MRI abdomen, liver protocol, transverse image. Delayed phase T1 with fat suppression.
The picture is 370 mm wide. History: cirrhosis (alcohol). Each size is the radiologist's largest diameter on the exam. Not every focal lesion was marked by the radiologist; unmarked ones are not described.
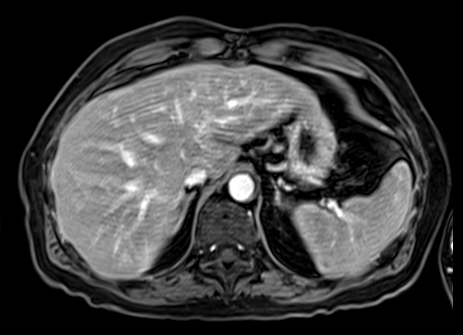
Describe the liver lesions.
There is an observation in segments 2 and 4. It is brighter than the liver in the delayed phase. This slice passes off its center. The radiologist also recorded an enhancing capsule in the delayed phase. Washout in the delayed phase was recorded for this lesion but is not obvious on this image.
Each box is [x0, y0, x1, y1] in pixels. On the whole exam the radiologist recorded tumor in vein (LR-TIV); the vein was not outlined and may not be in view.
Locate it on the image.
The observation lies within [188, 118, 219, 151].
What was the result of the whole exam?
Tissue diagnosis: well differentiated HCC.